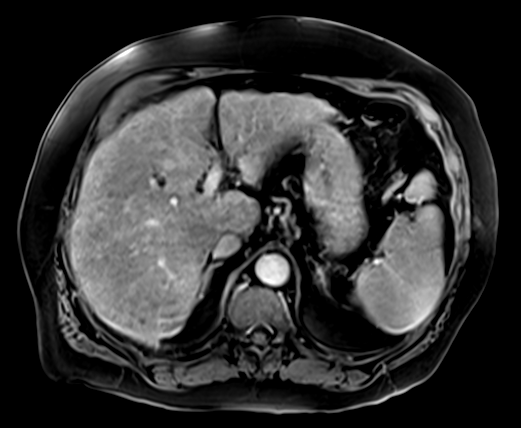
Hepatic MRI, transverse image.
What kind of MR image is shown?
Fat-suppressed T1, delayed phase.
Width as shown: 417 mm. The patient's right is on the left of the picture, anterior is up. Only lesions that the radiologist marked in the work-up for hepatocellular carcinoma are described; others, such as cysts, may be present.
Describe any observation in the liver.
An observation of 14 mm in segment 5 is seen. It is about isointense to the liver in the delayed phase and has an enhancing capsule. This slice passes off its center. The radiologist also recorded washout in the delayed phase, which is at most subtle on this image. An observation of 15 mm in segment 4 is seen. It is brighter than the liver in the delayed phase and shows no capsule. This slice passes off its center. The radiologist also recorded washout in the delayed phase, which is hard to see on this image.
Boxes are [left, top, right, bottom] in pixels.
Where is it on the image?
Position of the observation in segment 5: [131, 199, 141, 209]. Position of the observation in segment 4: [165, 160, 174, 170].
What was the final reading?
Whole exam. The observation in segment 5: LR-5, HCC by imaging. The observation in segment 4: LR-4, presumed dysplastic nodule.